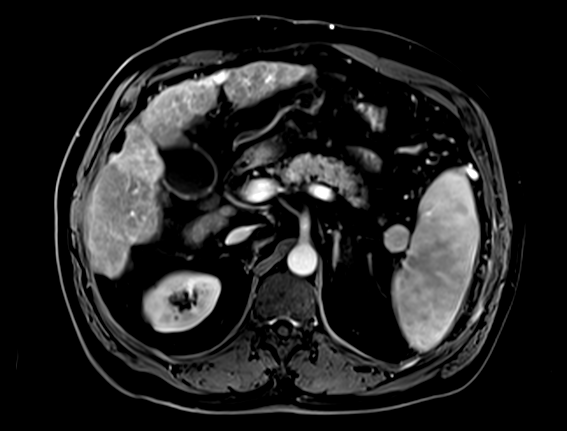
MRI abdomen, liver protocol, axial slice.
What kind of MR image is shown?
T1 fat-sat after contrast, portal venous phase.
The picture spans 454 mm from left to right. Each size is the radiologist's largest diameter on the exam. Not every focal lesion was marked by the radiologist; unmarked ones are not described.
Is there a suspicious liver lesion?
This image shows a 48 mm mass in segment 5. It is brighter than the liver in the portal venous phase. An enhancing capsule in the portal venous phase was recorded for this lesion. Washout in the portal venous phase was recorded for this lesion but is not obvious on this image.